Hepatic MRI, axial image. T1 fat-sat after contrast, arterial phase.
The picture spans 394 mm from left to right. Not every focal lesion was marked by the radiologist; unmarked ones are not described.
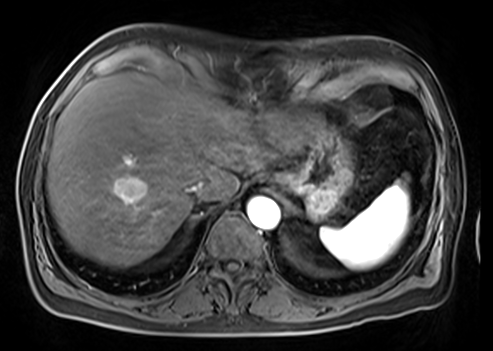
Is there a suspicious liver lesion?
There is a 30 mm lesion in segment VII. It is hyperenhancing in the arterial phase.
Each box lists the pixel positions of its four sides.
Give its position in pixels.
The lesion lies within left=115, top=179, right=145, bottom=200.
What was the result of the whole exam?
On the whole exam it was read as LR-5 (definitely HCC). Biopsy showed poorly differentiated hepatocellular carcinoma.